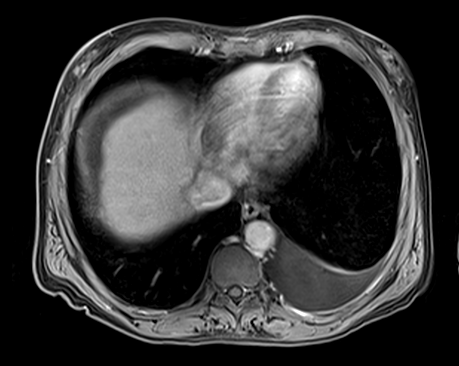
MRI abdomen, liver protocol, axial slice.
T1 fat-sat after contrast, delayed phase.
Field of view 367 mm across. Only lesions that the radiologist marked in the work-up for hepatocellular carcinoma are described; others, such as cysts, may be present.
Reading: This image shows an observation of 1.6 cm in segment VIII. It is about isointense to the liver in the delayed phase and has an enhancing capsule. The radiologist also recorded washout in the delayed phase, which is at most subtle on this image.
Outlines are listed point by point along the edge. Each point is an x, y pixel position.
The outline of the observation runs through 186,167 191,169 190,178 188,180 181,181 179,180 179,175.
Conclusion: With all sequences, the radiologist's category is LR-5 (definitely HCC). HCC by imaging criteria.